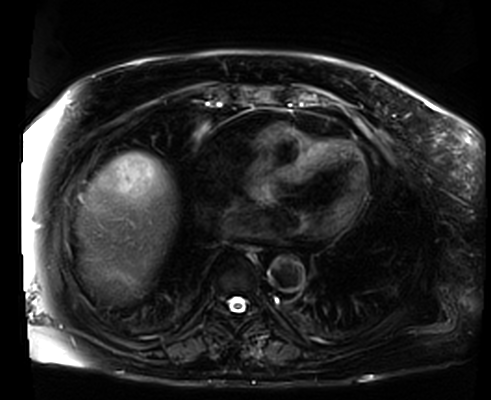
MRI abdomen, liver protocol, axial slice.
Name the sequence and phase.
Fat-suppressed T2.
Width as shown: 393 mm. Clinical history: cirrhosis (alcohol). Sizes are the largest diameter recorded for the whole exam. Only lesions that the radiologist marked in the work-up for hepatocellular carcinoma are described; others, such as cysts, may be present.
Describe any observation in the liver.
An observation of 57 mm in segment 8 is seen. It has high signal on T2.
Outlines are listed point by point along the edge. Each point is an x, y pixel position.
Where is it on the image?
Outline of the observation: 132,152 147,154 153,163 151,185 144,194 134,199 123,190 108,190 98,182 101,173 113,165 118,158.
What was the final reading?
With all sequences, the radiologist's category is LR-5, definitely HCC. HCC by imaging criteria.